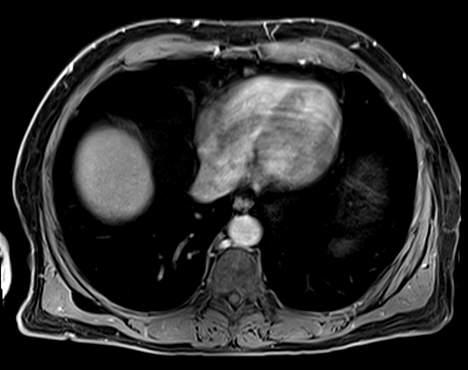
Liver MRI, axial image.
Portal venous phase T1 with fat suppression.
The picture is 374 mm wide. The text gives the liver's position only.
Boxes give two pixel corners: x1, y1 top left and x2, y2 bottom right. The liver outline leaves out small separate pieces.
The liver lies within x1=78 y1=127 x2=150 y2=221.